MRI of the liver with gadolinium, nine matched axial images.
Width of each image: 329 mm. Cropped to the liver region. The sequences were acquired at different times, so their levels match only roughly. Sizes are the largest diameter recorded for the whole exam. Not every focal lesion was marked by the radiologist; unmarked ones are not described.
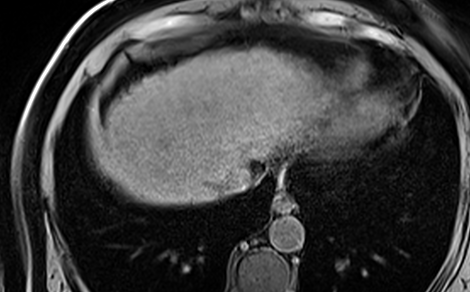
1. Pre-contrast T1 with fat suppression.
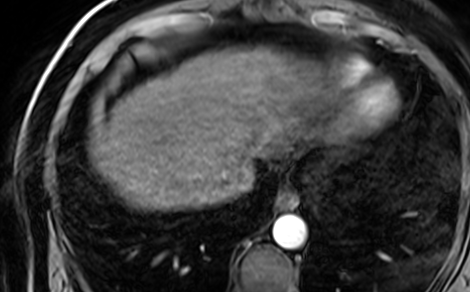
2. Arterial phase, first of three in one breath-hold.
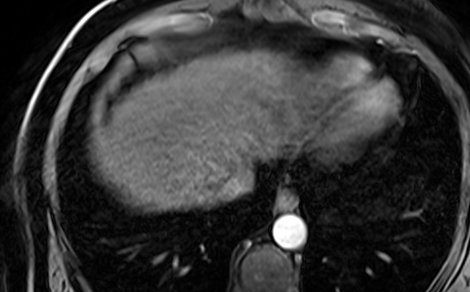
3. Arterial phase, second of three in one breath-hold.
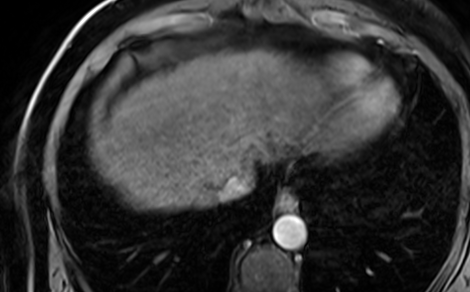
4. Arterial phase, third of three in one breath-hold.
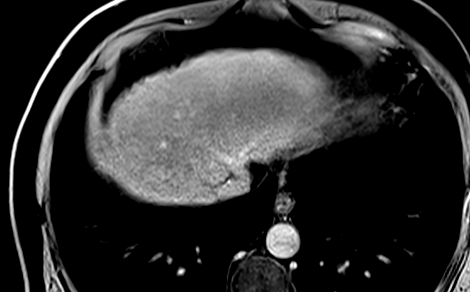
5. Portal venous phase T1 with fat suppression.
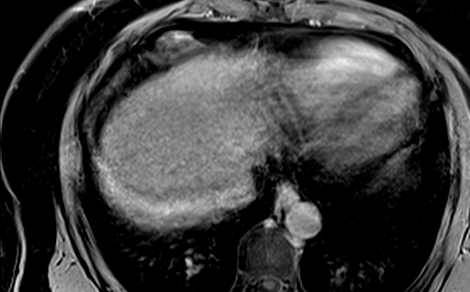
6. Delayed phase T1 with fat suppression.
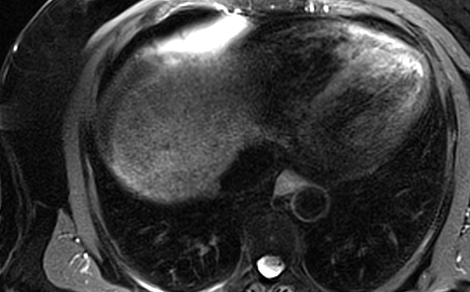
7. T2 with fat suppression.
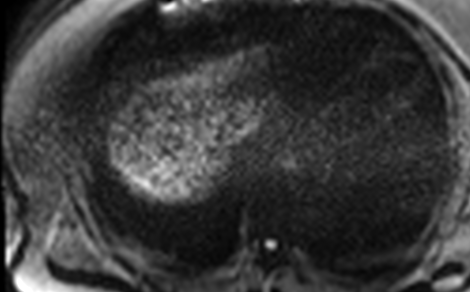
8. Diffusion-weighted, high b-value (b = 800 s/mm²).
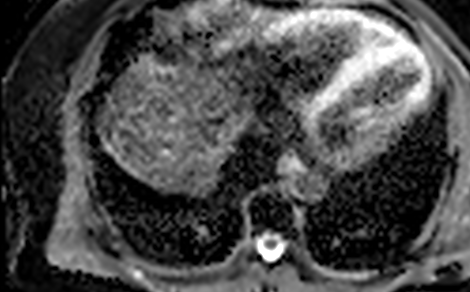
9. ADC map.
This patient had no HCC. The liver is cirrhotic.